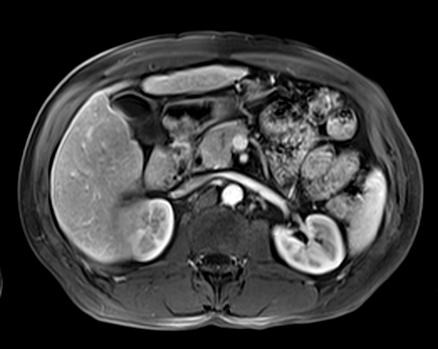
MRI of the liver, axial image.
Portal venous phase T1 with fat suppression.
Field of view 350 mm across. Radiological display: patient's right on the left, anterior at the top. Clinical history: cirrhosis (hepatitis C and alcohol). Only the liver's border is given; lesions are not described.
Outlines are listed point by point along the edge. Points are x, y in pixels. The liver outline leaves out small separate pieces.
Liver outline: 117,84 125,84 112,90 105,96 106,107 123,121 126,127 126,135 128,139 138,148 140,153 140,170 131,189 126,190 115,200 113,205 115,207 115,212 118,215 118,232 120,234 121,252 115,259 107,259 82,247 60,222 57,207 55,205 54,178 55,168 57,166 57,160 62,145 82,109 97,94 101,94. Another part of it: 206,69 239,69 245,70 246,72 240,76 235,76 229,81 207,86 205,88 153,91 143,85 143,82 151,79 168,79 172,75 193,74. A separate part of the liver in this plane: 158,148 165,156 167,171 154,184 152,184 148,180 148,168 154,157 154,153.